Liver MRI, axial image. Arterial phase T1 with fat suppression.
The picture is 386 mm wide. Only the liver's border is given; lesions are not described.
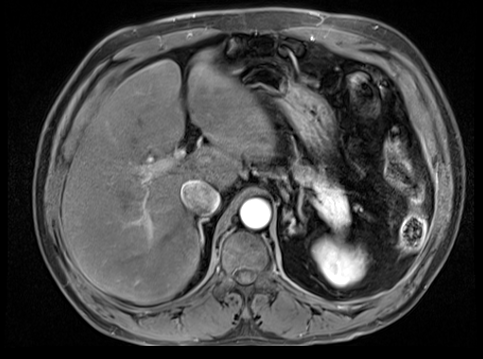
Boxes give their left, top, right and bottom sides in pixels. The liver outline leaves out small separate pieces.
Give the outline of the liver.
The liver lies within left=66, top=58, right=273, bottom=300.